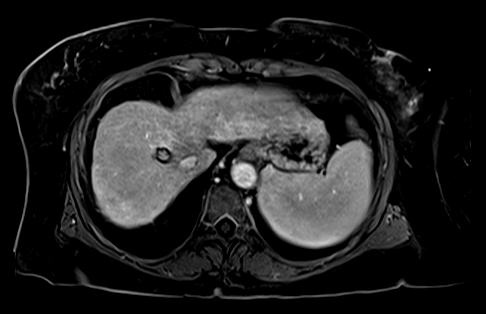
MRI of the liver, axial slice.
Fat-suppressed T1, delayed phase.
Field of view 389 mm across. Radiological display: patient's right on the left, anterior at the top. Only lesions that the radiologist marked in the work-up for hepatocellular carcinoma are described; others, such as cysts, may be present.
Reading: A lesion of 11 mm in segment 8 is seen. It shows no washout in the delayed phase and has no enhancing capsule. This slice passes off its center.
IMPRESSION: With all sequences, the radiologist's category is LI-RADS LR-3. Recorded as a presumed dysplastic nodule; not diagnosed as HCC.